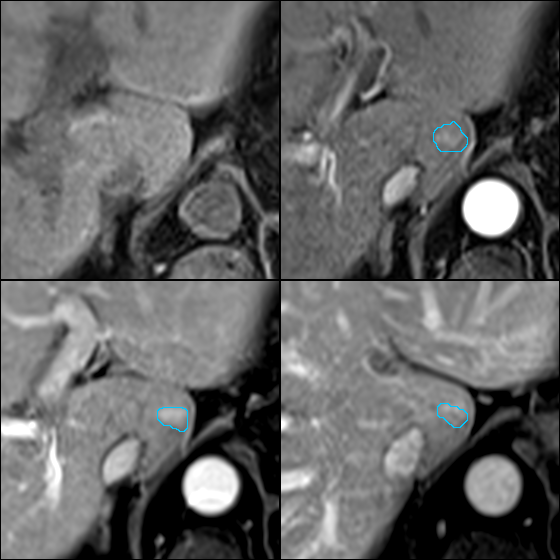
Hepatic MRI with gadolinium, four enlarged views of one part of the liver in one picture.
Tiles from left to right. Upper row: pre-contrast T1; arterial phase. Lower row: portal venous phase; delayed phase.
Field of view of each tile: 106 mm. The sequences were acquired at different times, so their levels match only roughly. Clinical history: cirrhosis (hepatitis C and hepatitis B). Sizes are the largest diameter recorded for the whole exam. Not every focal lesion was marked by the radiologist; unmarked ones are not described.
Reading: A nodule of 14 mm in segment 1 is seen. It shows arterial phase hyperenhancement. It stays brighter than the liver in the portal venous phase (no washout) and shows no capsule. It is about isointense to the liver in the delayed phase. It is not visible on pre-contrast T1.
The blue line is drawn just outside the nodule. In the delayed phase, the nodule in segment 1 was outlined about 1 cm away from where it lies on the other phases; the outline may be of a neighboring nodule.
IMPRESSION: Nodule of 14 mm in segment 1. LR-5, definitely HCC. Diagnosed as hepatocellular carcinoma on imaging.